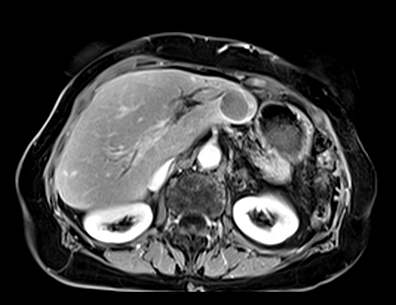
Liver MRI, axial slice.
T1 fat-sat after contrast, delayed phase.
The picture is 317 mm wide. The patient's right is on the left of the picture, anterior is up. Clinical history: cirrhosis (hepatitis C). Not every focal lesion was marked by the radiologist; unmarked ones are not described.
Findings: Lesion of 32 mm in the liver. It washes out in the delayed phase and is bordered by an enhancing capsule.
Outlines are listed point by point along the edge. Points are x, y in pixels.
Outline of the lesion: (233, 90) (245, 90) (256, 101) (256, 109) (248, 119) (241, 120) (239, 122) (233, 122) (226, 119) (221, 114) (220, 100) (227, 92) (231, 92).